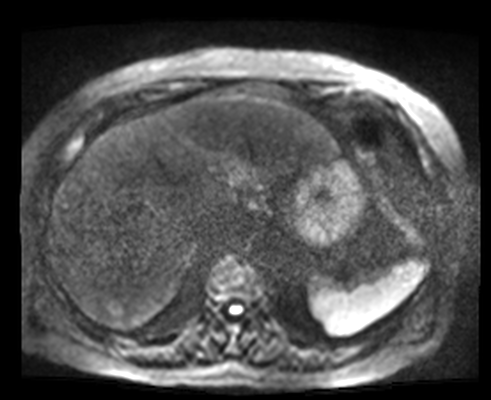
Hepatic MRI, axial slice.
Diffusion-weighted, high b-value (b = 800).
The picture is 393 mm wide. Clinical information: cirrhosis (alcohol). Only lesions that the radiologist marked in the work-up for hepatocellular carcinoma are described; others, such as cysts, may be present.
Findings: A 16 mm lesion in segment VII is seen. It is brighter than the liver on high b-value diffusion.
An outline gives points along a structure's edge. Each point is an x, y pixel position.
The outline of the lesion runs through (113, 302) (117, 302) (121, 306) (121, 314) (114, 314) (110, 310) (110, 305).